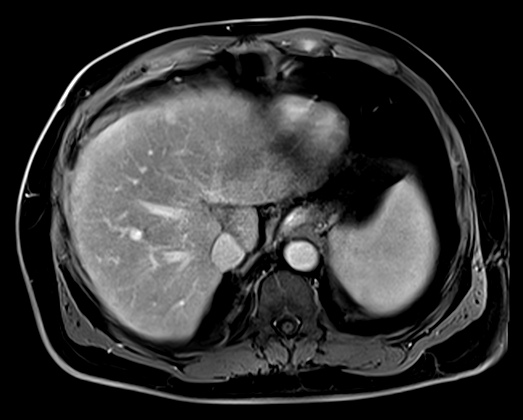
Liver MRI, transverse image.
T1 fat-sat after contrast, portal venous phase.
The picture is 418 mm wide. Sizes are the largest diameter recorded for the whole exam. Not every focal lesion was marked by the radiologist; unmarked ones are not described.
FINDINGS: This image shows an observation in segment 2. It stays brighter than the liver in the portal venous phase (no washout) and shows no capsule. This slice passes off its center.
Summary: On the whole exam it was read as LR-4, probably HCC. The radiologist's working diagnosis was a dysplastic nodule.